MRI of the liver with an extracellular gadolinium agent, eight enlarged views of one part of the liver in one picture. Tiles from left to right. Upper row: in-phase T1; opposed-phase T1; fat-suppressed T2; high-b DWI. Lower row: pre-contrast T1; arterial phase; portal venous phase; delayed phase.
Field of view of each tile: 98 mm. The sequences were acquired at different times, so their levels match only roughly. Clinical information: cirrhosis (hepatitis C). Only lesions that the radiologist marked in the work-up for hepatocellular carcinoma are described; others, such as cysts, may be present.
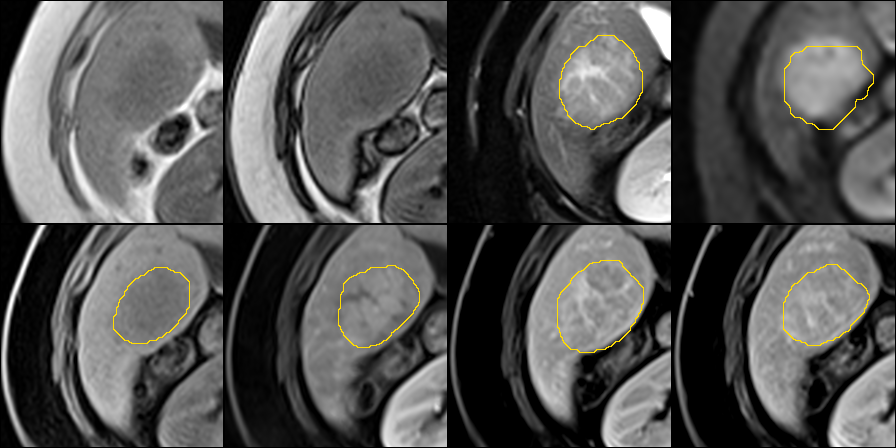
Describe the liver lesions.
An observation of 47 mm in segment 5 is seen. It has high signal on T2. It is hyperintense on high b-value diffusion. It has low signal on pre-contrast T1. It shows arterial phase hyperenhancement. It is partly darker than the liver in the portal venous phase (subtle washout). It has nearly the same signal as the liver in the delayed phase. The radiologist also recorded an enhancing capsule.
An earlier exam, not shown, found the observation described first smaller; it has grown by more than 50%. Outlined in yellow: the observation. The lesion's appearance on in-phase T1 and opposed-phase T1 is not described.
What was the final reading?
47 mm segment 5 observation. Further features on the exam: mosaic architecture. LI-RADS category LR-5 (definitely HCC). Tissue diagnosis: well differentiated HCC.